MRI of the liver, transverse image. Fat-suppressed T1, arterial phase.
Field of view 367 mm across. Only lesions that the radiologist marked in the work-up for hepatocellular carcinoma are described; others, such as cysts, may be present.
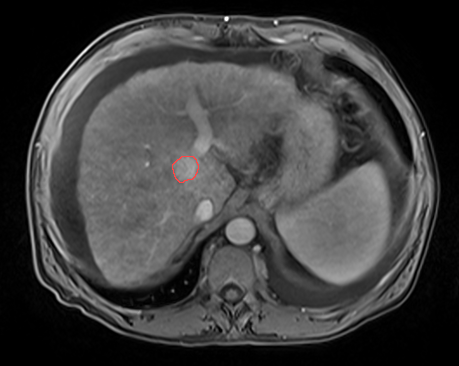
Findings: This image shows a 24 mm segment VIII observation. It is hyperintense in the arterial phase.
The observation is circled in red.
Impression: With all sequences, the radiologist's category is LI-RADS category LR-5 (definitely HCC). Biopsy showed hepatocellular carcinoma.